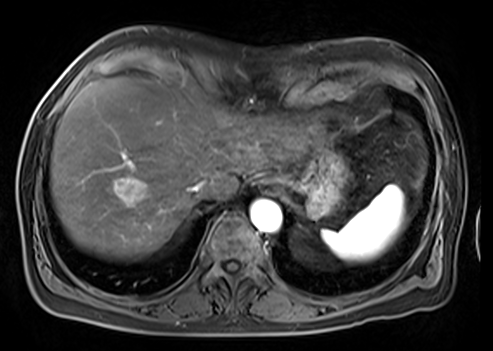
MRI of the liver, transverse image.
Arterial phase T1 with fat suppression.
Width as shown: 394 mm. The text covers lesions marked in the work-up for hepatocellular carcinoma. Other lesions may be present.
Findings: This image shows a 3.0 cm segment 7 observation. It enhances more than the liver in the arterial phase.
Conclusion: With all sequences, the radiologist's category is LR-5, definitely HCC. Tissue diagnosis: poorly differentiated HCC.